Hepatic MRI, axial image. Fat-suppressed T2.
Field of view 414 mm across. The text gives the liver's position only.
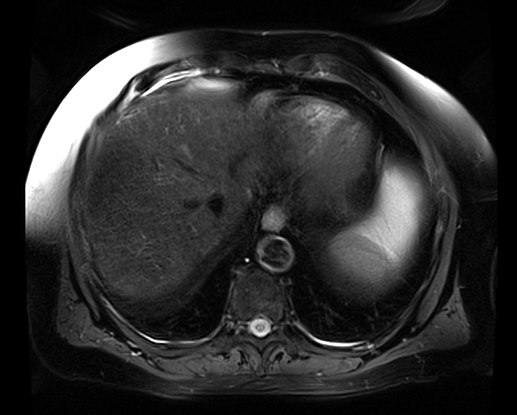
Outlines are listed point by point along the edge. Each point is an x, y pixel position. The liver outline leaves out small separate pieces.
The liver's border passes through 194,90 212,90 221,95 230,101 244,116 258,123 268,133 271,139 254,174 242,211 210,250 201,264 175,290 158,296 136,298 123,293 111,284 106,279 98,262 97,244 95,242 94,235 94,195 97,188 98,173 106,154 109,140 132,113 141,108 145,108 152,102 157,102.